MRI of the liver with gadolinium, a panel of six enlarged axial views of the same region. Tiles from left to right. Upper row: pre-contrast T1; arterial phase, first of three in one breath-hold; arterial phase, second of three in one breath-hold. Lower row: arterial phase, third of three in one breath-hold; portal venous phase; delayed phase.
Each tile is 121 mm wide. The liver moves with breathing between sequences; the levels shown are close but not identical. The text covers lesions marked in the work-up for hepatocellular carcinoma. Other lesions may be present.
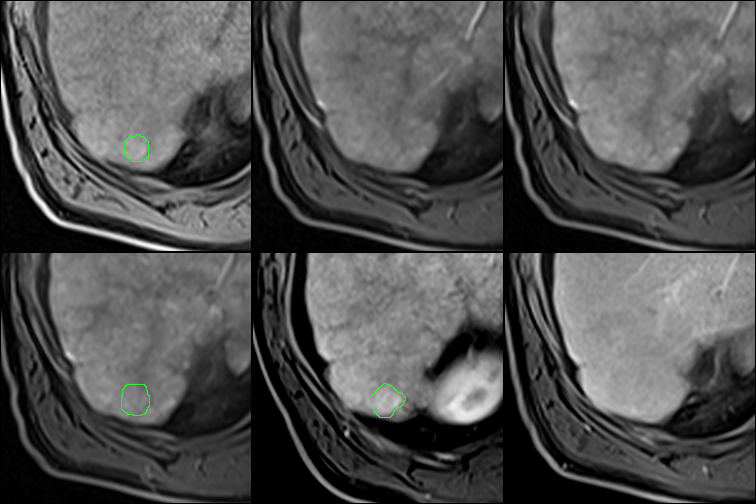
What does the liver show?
There is a 16 mm segment 7 observation. It has high signal on pre-contrast T1. It is brighter than the liver in the arterial phase. It remains hyperintense to the liver in the portal venous phase without washout and has no enhancing capsule. It cannot be told from the liver in the delayed phase.
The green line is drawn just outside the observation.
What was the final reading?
16 mm observation in segment 7. LI-RADS category LR-3 (intermediate probability of malignancy). The radiologist's working diagnosis was a dysplastic nodule.